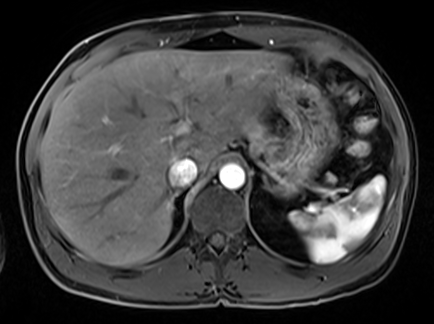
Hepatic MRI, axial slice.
Fat-suppressed T1, arterial phase.
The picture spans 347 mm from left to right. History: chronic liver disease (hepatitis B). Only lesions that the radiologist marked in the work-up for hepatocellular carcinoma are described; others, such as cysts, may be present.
No hepatocellular carcinoma was diagnosed in this patient.
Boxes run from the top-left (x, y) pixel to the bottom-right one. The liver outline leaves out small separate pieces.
The liver lies within (43, 53) to (289, 261).